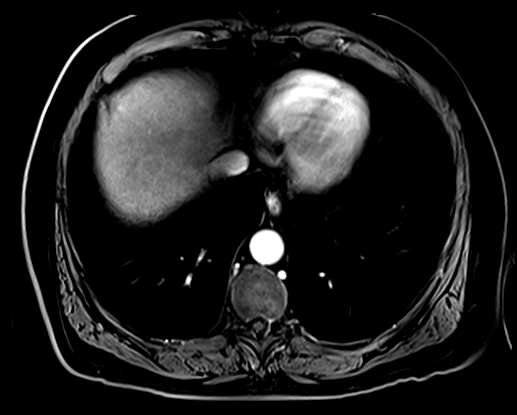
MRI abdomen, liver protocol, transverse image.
Fat-suppressed T1, portal venous phase.
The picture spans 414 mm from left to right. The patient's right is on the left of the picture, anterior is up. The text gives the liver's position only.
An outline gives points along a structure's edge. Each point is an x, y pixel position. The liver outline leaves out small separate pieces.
Liver outline: 169,69 189,69 193,71 207,72 223,80 235,89 229,117 227,119 227,137 224,141 224,146 204,163 203,168 206,184 196,196 158,219 154,219 150,222 143,222 141,224 125,224 117,219 110,209 108,202 102,194 102,189 97,176 95,148 97,146 97,136 99,133 100,123 102,122 103,115 108,106 130,85 151,72 166,71.